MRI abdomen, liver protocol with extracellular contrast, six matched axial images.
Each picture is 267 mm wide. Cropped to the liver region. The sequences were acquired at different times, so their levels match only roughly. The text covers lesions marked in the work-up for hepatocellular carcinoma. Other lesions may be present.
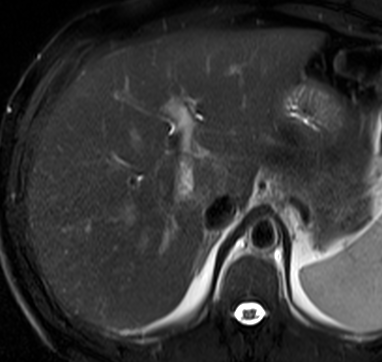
Image 1: T2 with fat suppression. The 2.2 cm lesion in segment 8 has no correlate on T2.
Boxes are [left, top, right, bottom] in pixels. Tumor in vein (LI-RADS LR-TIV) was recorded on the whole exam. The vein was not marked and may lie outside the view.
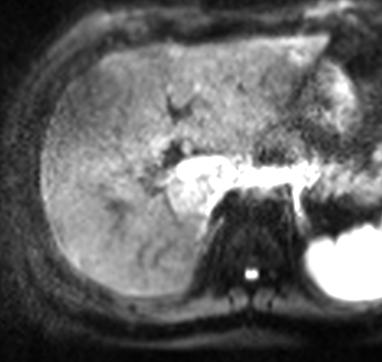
Image 2: DWI at high b-value, b600. The lesion in segment 8 cannot be told from the liver on high b-value diffusion.
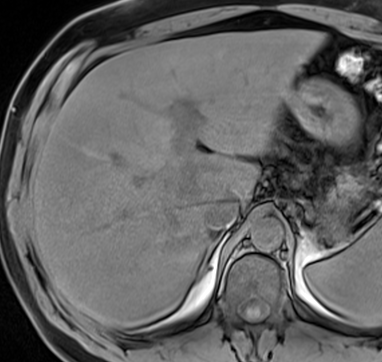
Image 3: Pre-contrast T1 with fat suppression. The lesion in segment 8 is about isointense to the liver on pre-contrast T1. Bounding box of the lesion in segment 8: [88, 131, 107, 154].
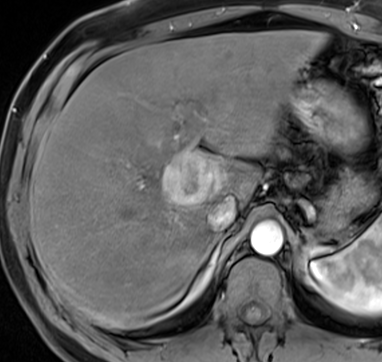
Image 4: T1 fat-sat after contrast, arterial phase. The lesion in segment 8 cannot be told from the liver in the arterial phase.
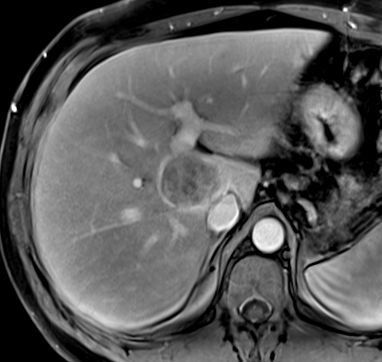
Image 5: T1 fat-sat after contrast, portal venous phase. The lesion in segment 8 has no correlate in the portal venous phase.
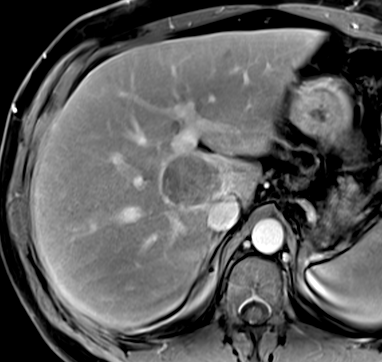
Image 6: Fat-suppressed T1, delayed phase. The lesion in segment 8 is not visible in the delayed phase.
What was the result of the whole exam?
Lesion of 2.2 cm in segment 8. LI-RADS LR-3. Biopsy showed a dysplastic nodule. A further 7.0 cm segment 1 lesion is also in view (recorded as HCC). Also in view: a 1.9 cm segment 7 lesion (LR-5, biopsy-proven HCC).